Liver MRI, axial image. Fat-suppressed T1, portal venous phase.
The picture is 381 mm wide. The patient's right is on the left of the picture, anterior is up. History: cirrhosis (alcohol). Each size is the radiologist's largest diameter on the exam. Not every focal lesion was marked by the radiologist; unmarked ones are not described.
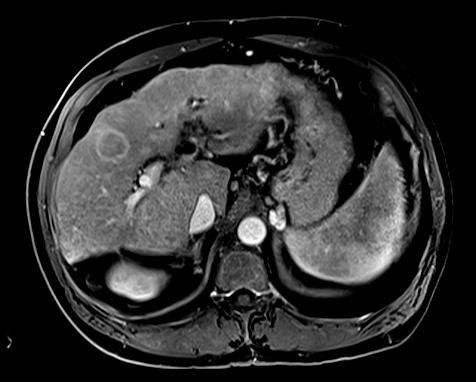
Reading: This image shows a lesion of 2.8 cm in segment VIII. It does not wash out in the portal venous phase and has an enhancing capsule.
Impression: Reading of the full exam: LI-RADS LR-5. HCC by imaging criteria.